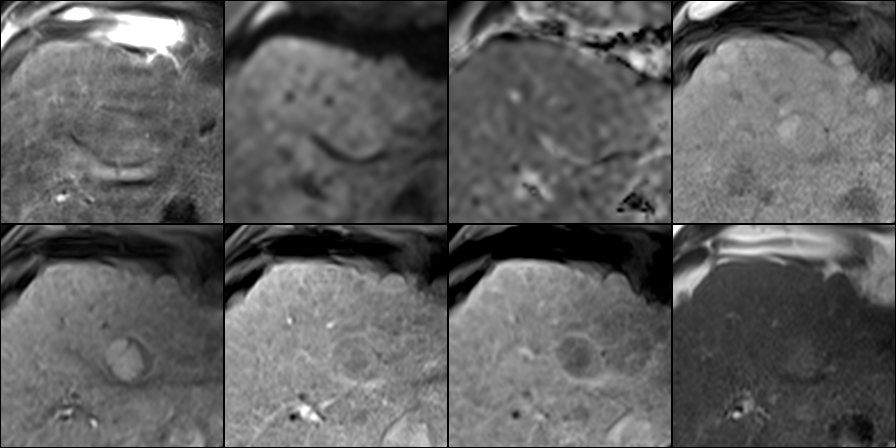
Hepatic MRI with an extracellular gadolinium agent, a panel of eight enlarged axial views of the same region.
Tiles from left to right. Upper row: fat-suppressed T2; high-b DWI; ADC map; pre-contrast T1. Lower row: arterial phase; portal venous phase; delayed phase; T2 HASTE.
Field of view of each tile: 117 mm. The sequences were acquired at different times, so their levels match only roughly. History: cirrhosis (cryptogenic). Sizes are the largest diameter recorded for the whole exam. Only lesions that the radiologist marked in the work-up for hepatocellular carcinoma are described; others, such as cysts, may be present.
{"findings": "An observation of 3.1 cm in segment IV is seen. It has nearly the same signal as the liver on pre-contrast T1. It shows arterial phase hyperenhancement. It shows washout in the portal venous phase and is bordered by an enhancing capsule. It washes out in the delayed phase. It cannot be told from the liver on T2, on high b-value diffusion or on the ADC map. There is no restricted diffusion.",
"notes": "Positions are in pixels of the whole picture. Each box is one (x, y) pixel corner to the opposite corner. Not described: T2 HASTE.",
"position": "On the delayed phase tile, the observation lies within (555, 333) to (606, 382).", "impression": "3.1 cm observation in segment IV. Major features: arterial phase hyperenhancement, washout and an enhancing capsule. Further features on the exam: fat in the lesion. LR-5 (definitely HCC). HCC by imaging criteria."}